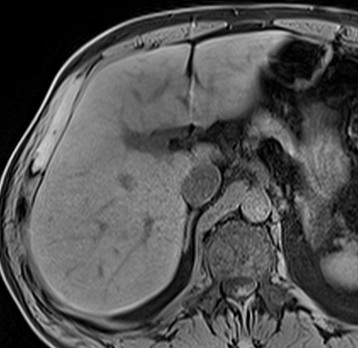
Hepatic MRI with extracellular contrast, six matched axial images.
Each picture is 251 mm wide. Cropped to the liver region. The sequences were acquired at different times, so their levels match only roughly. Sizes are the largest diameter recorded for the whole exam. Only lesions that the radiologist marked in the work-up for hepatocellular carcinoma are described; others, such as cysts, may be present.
(1/6) Unenhanced T1 fat-sat.
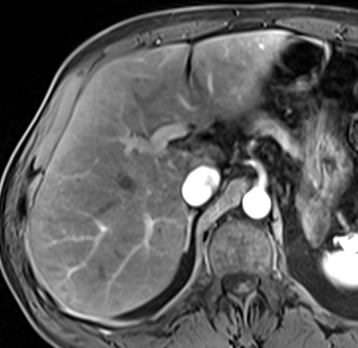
(2/6) Arterial phase T1 with fat suppression.
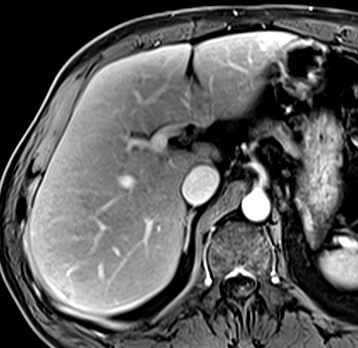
(3/6) Portal venous phase T1 with fat suppression.
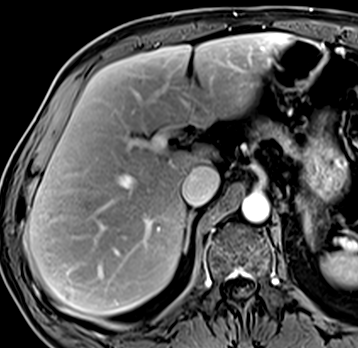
(4/6) T1 fat-sat after contrast, delayed phase.
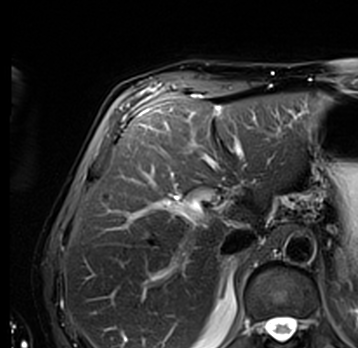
(5/6) Fat-suppressed T2.
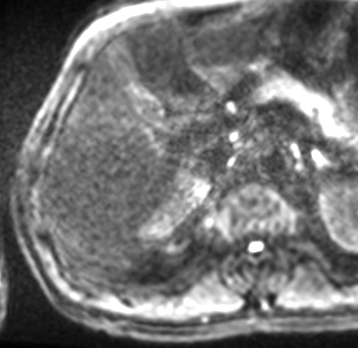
(6/6) DWI at high b-value (b = 800).
{"impression": "No HCC was found on this exam. No cirrhosis was recorded."}